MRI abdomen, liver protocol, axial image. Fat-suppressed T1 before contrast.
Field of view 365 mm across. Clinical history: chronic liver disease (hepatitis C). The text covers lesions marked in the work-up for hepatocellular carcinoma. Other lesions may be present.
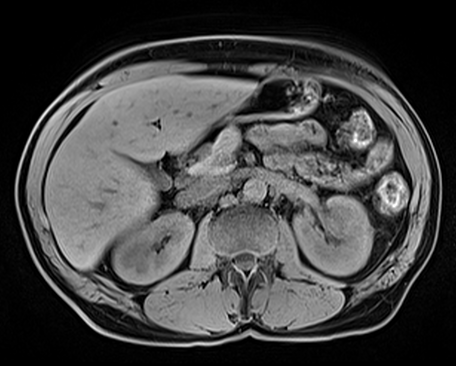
Impression: No HCC was found on this exam.